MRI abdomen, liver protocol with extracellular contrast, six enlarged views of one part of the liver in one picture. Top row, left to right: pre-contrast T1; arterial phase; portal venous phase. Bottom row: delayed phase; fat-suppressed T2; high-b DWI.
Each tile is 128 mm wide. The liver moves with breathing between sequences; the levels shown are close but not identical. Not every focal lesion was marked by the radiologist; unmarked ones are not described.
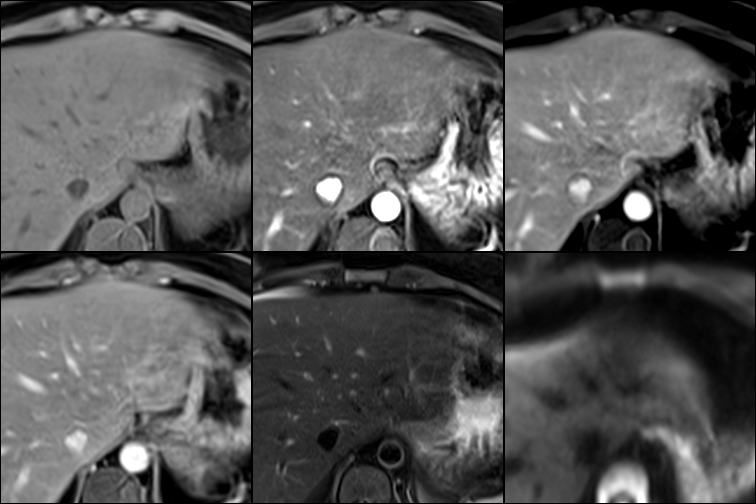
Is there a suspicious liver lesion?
No hepatocellular carcinoma was diagnosed in this patient. Chronic liver disease without cirrhosis.